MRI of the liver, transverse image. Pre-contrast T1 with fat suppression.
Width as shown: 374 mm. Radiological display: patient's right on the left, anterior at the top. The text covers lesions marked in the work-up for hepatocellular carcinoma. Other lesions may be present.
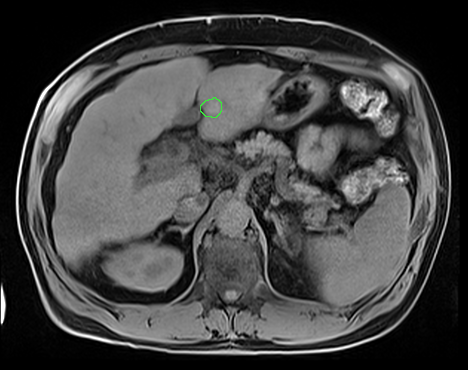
Reading: Observation of 16 mm in segment III. It has nearly the same signal as the liver on pre-contrast T1.
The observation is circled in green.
Summary: Reading of the full exam: LI-RADS category LR-4 (probably HCC). Biopsy showed moderately differentiated hepatocellular carcinoma.